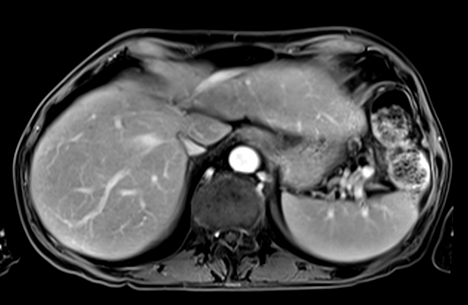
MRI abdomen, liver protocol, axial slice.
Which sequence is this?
Delayed phase T1 with fat suppression.
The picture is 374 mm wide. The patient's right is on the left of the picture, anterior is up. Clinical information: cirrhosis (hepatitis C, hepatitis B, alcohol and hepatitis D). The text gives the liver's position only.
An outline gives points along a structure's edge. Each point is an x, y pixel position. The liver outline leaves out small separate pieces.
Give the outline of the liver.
The outline of the liver runs through 252,59 304,59 308,62 313,62 322,70 325,76 347,96 353,108 358,113 362,126 356,134 346,141 329,141 327,143 319,143 316,138 311,138 298,132 290,132 276,126 270,126 257,119 249,119 247,117 243,119 228,119 227,123 230,126 229,128 223,129 204,140 187,157 175,217 172,221 171,227 158,240 151,242 139,251 126,257 86,257 72,252 54,236 35,205 31,187 31,160 50,124 74,102 93,92 101,84 111,78 120,77 140,66 151,65 169,69 202,69 212,68 214,66 230,65 232,63.